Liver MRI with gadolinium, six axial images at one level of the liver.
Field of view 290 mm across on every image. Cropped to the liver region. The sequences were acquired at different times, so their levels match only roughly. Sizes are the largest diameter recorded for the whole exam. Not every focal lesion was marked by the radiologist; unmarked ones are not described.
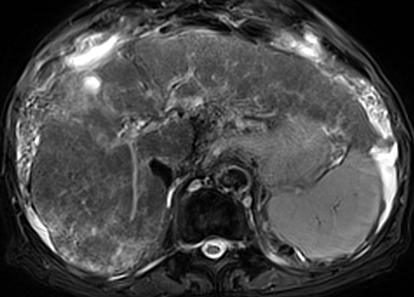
(1/6) T2 fat-sat.
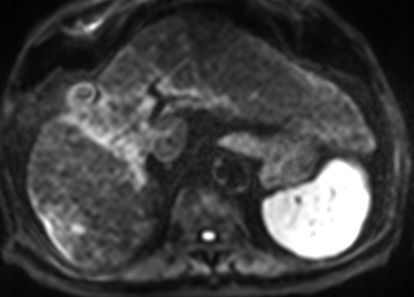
(2/6) DWI at high b-value (b = 800). A 13 mm segment VII nodule is hyperintense on high b-value diffusion.
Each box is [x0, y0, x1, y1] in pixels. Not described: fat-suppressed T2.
Bounding box of the nodule: [71, 224, 86, 233].
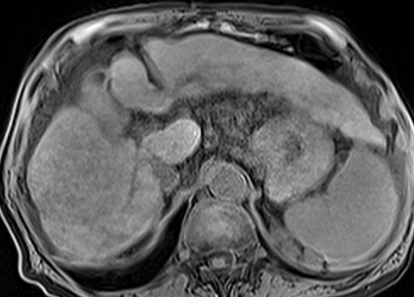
(3/6) Fat-suppressed T1 before contrast. The nodule has no correlate on pre-contrast T1.
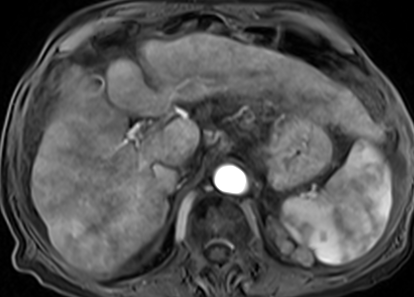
(4/6) Arterial phase T1 with fat suppression. The nodule enhances more than the liver in the arterial phase. The nodule lies within [72, 219, 83, 235].
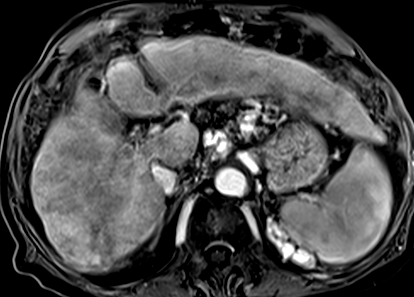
(5/6) Portal venous phase T1 with fat suppression. The nodule stays brighter than the liver in the portal venous phase (no washout) and shows no capsule. Position of the nodule: [63, 223, 76, 236].
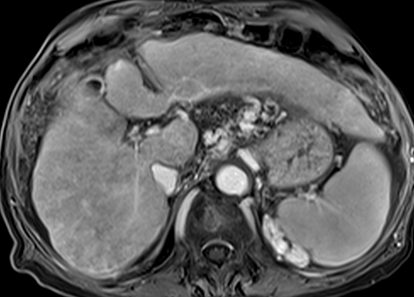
(6/6) Delayed phase T1 with fat suppression. The nodule shows subtle washout in the delayed phase. Position of the nodule: [72, 224, 86, 234].
Major features: arterial phase hyperenhancement and washout. LI-RADS LR-5. Biopsy: moderately differentiated hepatocellular carcinoma.